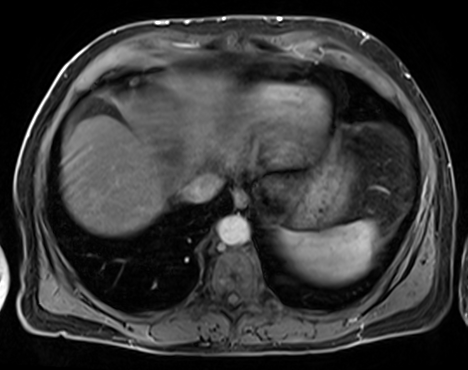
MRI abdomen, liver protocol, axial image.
T1 fat-sat after contrast, arterial phase.
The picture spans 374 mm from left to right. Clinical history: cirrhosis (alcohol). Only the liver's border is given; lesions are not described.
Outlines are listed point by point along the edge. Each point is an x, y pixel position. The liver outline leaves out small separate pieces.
The outline of the liver runs through 170,72 218,74 230,76 242,82 236,109 226,136 200,169 185,184 175,190 161,204 156,213 144,224 124,236 108,236 91,231 72,212 65,197 63,187 63,154 65,147 80,125 104,117 119,123 132,133 139,142 141,140 139,132 122,111 116,100 116,96 124,90 139,87.